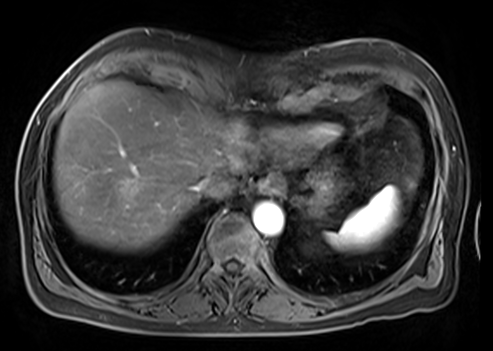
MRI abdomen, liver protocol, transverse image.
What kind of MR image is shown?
Arterial phase T1 with fat suppression.
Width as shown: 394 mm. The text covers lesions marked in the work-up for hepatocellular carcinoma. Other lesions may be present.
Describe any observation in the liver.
There is a 3.0 cm mass in segment 7. It is hyperenhancing in the arterial phase. It is cut away from its widest part here.
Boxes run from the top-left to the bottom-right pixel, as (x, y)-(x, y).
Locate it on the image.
The mass lies within (118, 182)-(141, 198).
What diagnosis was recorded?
Reading of the full exam: LI-RADS category LR-5 (definitely HCC). Tissue diagnosis: poorly differentiated HCC.